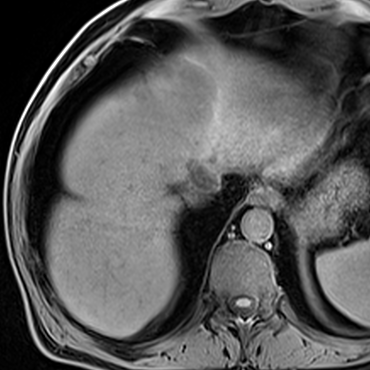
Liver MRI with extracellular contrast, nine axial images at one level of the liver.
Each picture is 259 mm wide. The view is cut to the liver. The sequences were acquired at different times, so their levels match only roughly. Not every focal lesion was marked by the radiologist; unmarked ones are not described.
(1/9) Pre-contrast T1 with fat suppression.
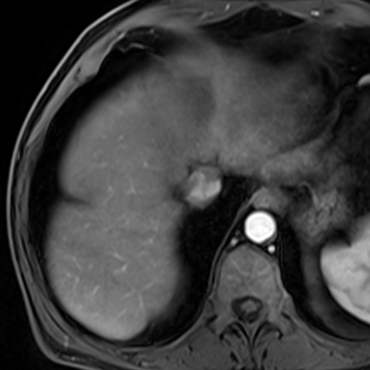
(2/9) Fat-suppressed T1, arterial phase.
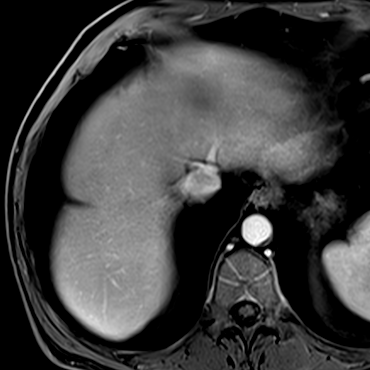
(3/9) Fat-suppressed T1, portal venous phase.
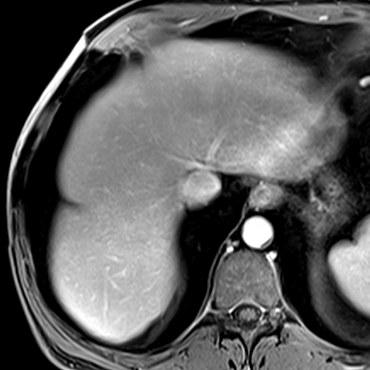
(4/9) Fat-suppressed T1, delayed phase.
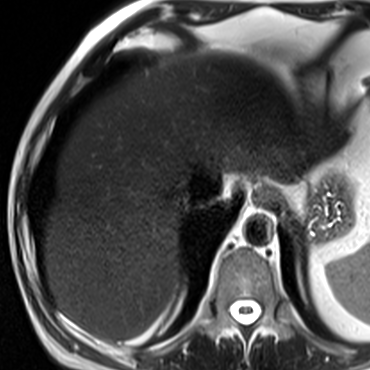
(5/9) Single-shot T2 without fat suppression.
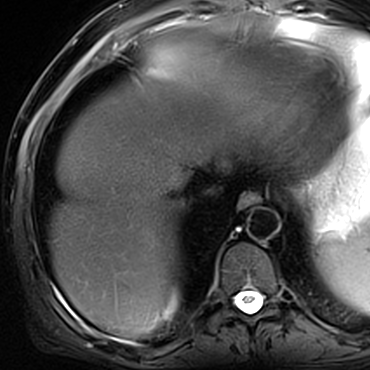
(6/9) T2 with fat suppression.
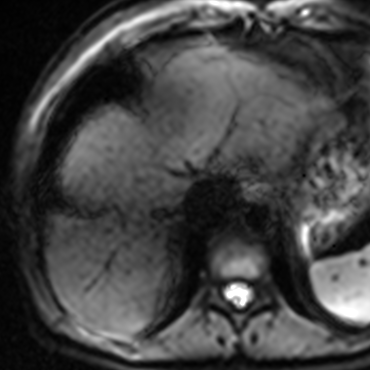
(7/9) DWI at low b-value (b = 50).
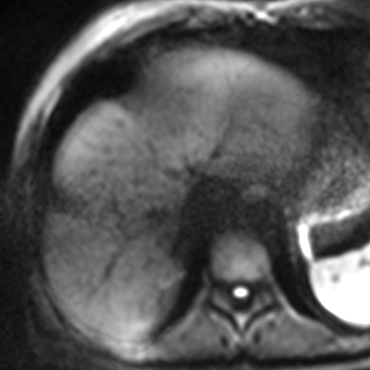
(8/9) DWI at high b-value, b800.
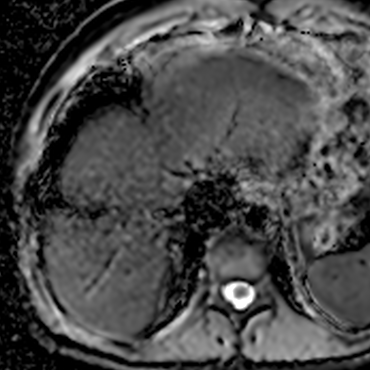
(9/9) ADC map.
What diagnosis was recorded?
This patient had no HCC. The liver is cirrhotic.